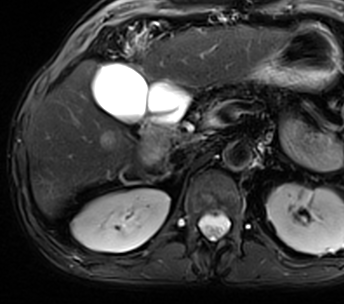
Hepatic MRI with gadolinium, seven axial images at one level of the liver.
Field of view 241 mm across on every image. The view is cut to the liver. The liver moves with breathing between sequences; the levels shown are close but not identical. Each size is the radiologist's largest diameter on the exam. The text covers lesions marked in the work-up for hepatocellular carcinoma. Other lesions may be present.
(1/7) T2 with fat suppression. A 15 mm segment V lesion is hyperintense on T2.
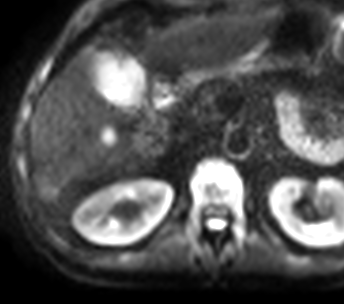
(2/7) DWI at high b-value (b = 800 s/mm²). The lesion is much brighter than the liver on high b-value diffusion.
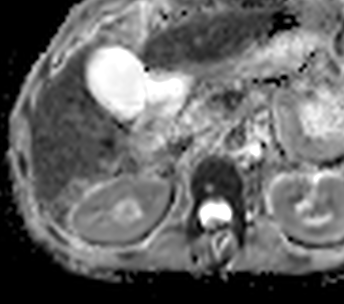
(3/7) ADC map. The lesion is visible on the ADC map.
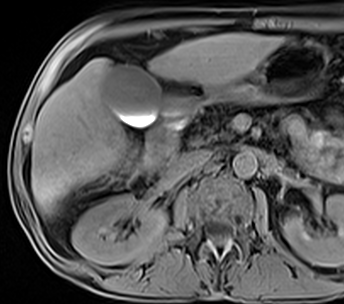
(4/7) Pre-contrast T1 with fat suppression. The lesion is darker than the liver on pre-contrast T1.
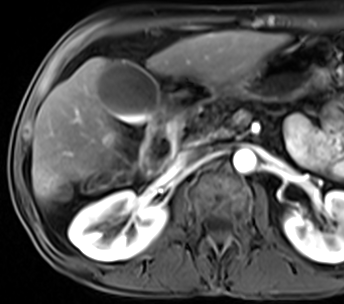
(5/7) Fat-suppressed T1, arterial phase. The lesion shows arterial phase hyperenhancement.
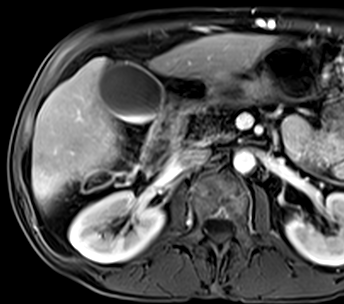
(6/7) T1 fat-sat after contrast, portal venous phase. The lesion shows no washout in the portal venous phase and shows no capsule.
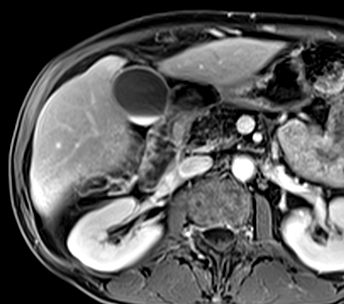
(7/7) Delayed phase T1 with fat suppression. The lesion has nearly the same signal as the liver in the delayed phase.
Conclusion: Lesion of 15 mm in segment V. Major LI-RADS features recorded: arterial phase hyperenhancement. LI-RADS category LR-4 (probably HCC). The major features alone give LR-3; ancillary features allow a step up to LR-4. Biopsy: moderately differentiated hepatocellular carcinoma.